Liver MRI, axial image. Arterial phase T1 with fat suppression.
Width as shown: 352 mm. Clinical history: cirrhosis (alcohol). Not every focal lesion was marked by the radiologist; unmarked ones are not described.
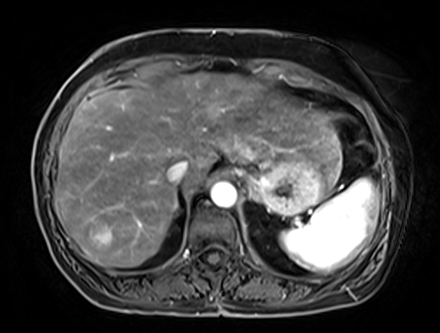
{"findings": "There is a lesion of 30 mm in segment 7. It shows arterial phase hyperenhancement.", "impression": "On the whole exam it was read as LI-RADS category LR-5 (definitely HCC). HCC by imaging criteria."}